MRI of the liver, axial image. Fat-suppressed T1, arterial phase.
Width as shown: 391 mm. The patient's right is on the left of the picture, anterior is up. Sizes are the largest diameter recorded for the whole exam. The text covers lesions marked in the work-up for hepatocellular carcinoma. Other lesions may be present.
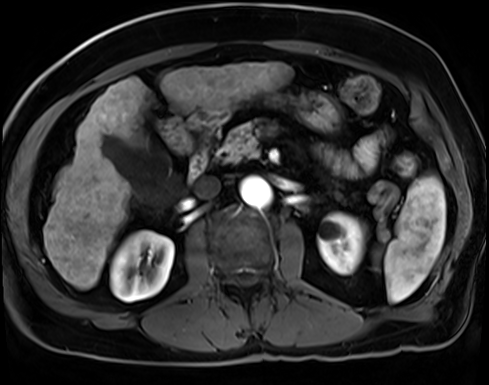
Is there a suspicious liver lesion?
4.5 cm segment IV lesion. It is brighter than the liver in the arterial phase. This slice passes off its center.